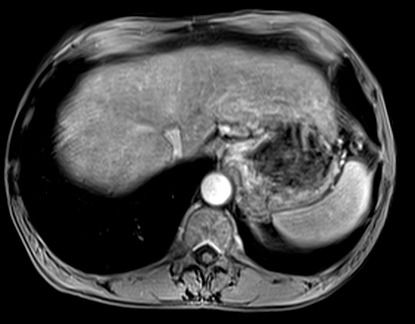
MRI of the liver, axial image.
Fat-suppressed T1, portal venous phase.
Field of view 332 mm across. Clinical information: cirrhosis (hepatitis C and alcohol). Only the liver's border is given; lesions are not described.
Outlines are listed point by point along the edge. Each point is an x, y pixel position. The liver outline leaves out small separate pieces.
The outline of the liver runs through 210,48 249,51 251,53 264,54 271,57 282,57 299,63 315,72 321,80 330,101 331,114 334,121 333,136 329,135 317,123 304,117 214,117 210,121 212,127 211,132 205,138 201,139 188,153 185,151 184,128 179,123 174,123 163,128 162,138 168,145 169,162 153,169 148,174 133,182 119,185 101,184 87,180 74,172 61,152 62,118 71,99 88,78 95,72 112,68 114,66 126,65 128,63 139,62 141,60 156,59 158,57 173,56 186,51 208,50.